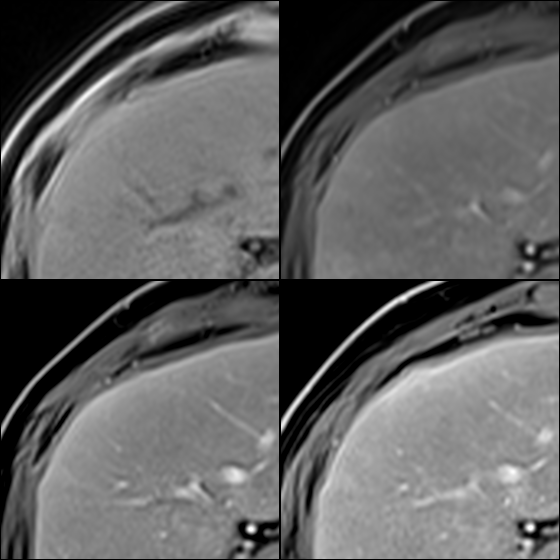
Hepatic MRI with an extracellular gadolinium agent, a panel of four enlarged axial views of the same region.
Tiles from left to right. Upper row: pre-contrast T1; early post-contrast T1. Lower row: portal venous phase; delayed phase.
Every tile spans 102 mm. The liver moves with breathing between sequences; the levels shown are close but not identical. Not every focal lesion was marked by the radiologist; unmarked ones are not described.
- Impression: No hepatocellular carcinoma was diagnosed in this patient. Known cirrhosis.